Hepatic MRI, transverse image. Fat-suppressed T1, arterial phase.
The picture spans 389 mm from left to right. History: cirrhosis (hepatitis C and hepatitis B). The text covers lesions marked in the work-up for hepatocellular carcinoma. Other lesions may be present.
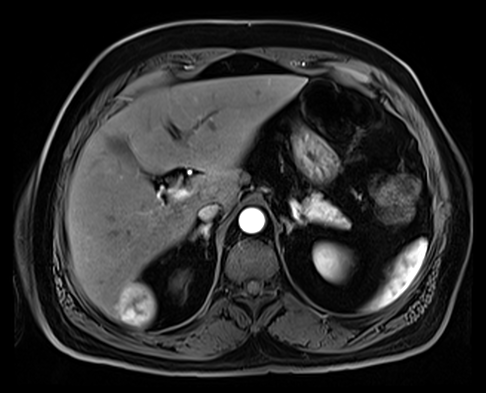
Reading: This image shows a 50 mm observation in segments 6 and 7. It is hyperenhancing in the arterial phase. It is cut away from its widest part here.
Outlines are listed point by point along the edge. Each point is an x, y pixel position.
The outline of the observation runs through 127,285 144,285 151,291 153,295 153,316 150,321 145,324 129,324 125,321 122,321 117,312 117,304 120,300 120,294.
Impression: With all sequences, the radiologist's category is LR-5 (definitely HCC). HCC by imaging criteria.